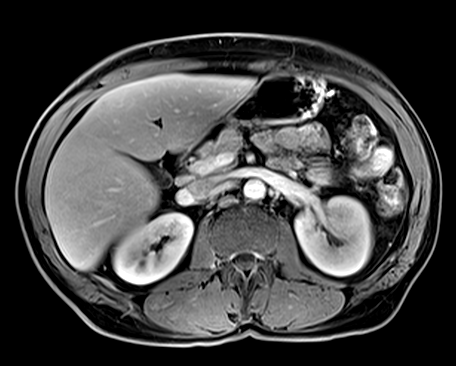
Liver MRI, axial slice.
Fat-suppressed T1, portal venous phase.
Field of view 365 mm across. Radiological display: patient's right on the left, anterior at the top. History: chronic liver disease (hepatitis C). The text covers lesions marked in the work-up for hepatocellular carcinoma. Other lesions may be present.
Conclusion: This patient had no HCC.
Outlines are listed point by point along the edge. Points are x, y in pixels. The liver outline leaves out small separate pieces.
The outline of the liver runs through 168,75 214,77 231,81 252,81 252,83 232,106 222,110 218,117 210,125 202,129 193,141 184,144 179,149 174,151 167,149 162,156 156,159 151,159 138,156 116,146 112,146 110,148 116,156 128,159 145,172 156,192 156,202 141,217 116,233 107,242 101,254 90,266 81,269 65,257 57,239 54,236 53,226 47,209 48,176 68,136 84,119 84,117 106,97 106,95 114,90 132,86 141,81 149,80 151,78 166,77.